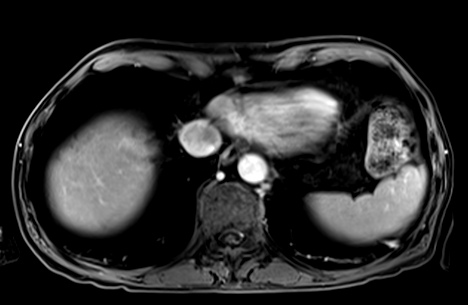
MRI of the liver, fat-suppressed T1, delayed phase, series of seven axial images through the liver, cranial to caudal.
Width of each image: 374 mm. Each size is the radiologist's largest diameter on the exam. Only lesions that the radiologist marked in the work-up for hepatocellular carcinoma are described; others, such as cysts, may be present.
Image 1 of 7
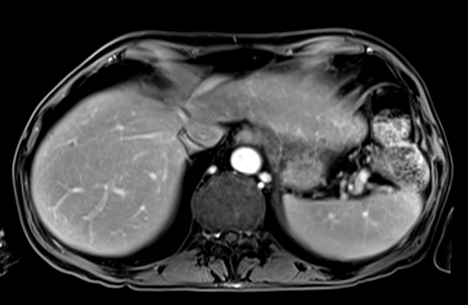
Image 2 of 7
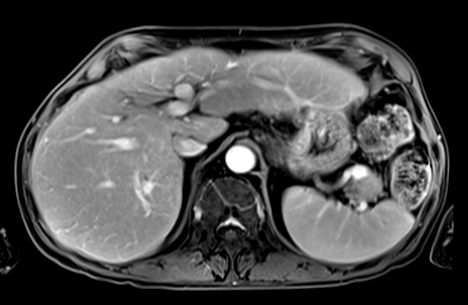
Image 3 of 7
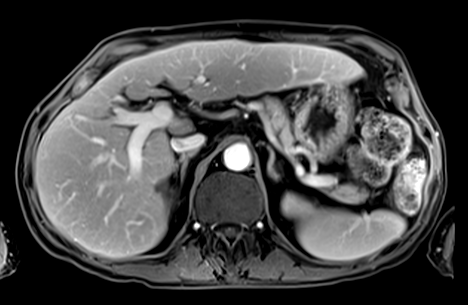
Image 4 of 7
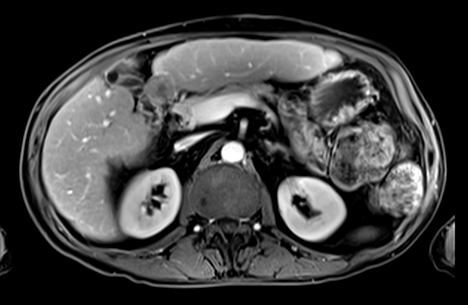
Image 5 of 7: A 26 mm observation in segment III washes out in the delayed phase.
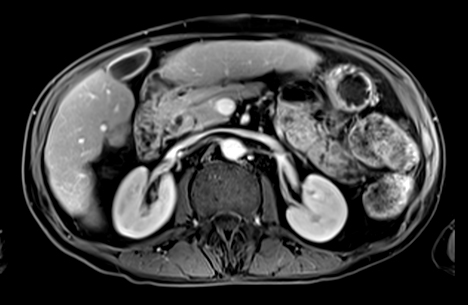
Image 6 of 7
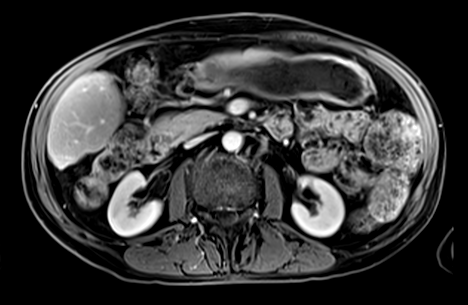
Image 7 of 7
FINDINGS: The 12 mm segment III observation is not visible in the delayed phase.
Summary: Two lesions marked on this exam: 12 mm observation in segment III, LR-4, presumed dysplastic nodule; 26 mm observation in segment III, LR-5, biopsy-proven HCC. Recorded pattern: single tumor; Barcelona criteria: early stage. Background: cirrhosis. Background liver as recorded for the exam: extensive cirrhotic distortion and a nodular contour.